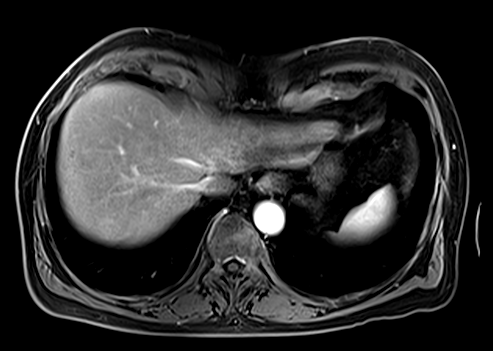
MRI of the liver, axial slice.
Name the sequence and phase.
T1 fat-sat after contrast, delayed phase.
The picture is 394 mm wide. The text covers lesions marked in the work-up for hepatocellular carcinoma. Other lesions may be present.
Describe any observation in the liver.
30 mm mass in segment VII. It has nearly the same signal as the liver in the delayed phase. It is cut away from its widest part here. The radiologist also recorded an enhancing capsule in the delayed phase. Washout in the delayed phase was recorded for this lesion and is subtle at most on this image.
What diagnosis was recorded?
With all sequences, the radiologist's category is LR-5 (definitely HCC). Tissue diagnosis: poorly differentiated HCC.